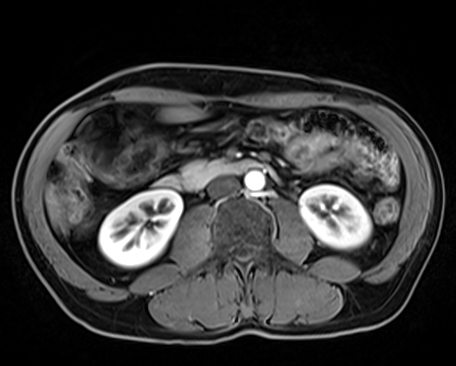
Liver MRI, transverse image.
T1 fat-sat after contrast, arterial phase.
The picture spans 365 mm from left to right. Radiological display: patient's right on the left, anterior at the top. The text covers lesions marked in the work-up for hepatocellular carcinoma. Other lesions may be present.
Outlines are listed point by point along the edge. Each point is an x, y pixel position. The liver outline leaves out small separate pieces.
Liver outline: 192,105 206,113 205,116 178,121 160,120 157,118 159,112 166,108. A separate part of the liver in this plane: 49,188 54,189 59,205 59,228 57,231 53,228 47,202 47,193.